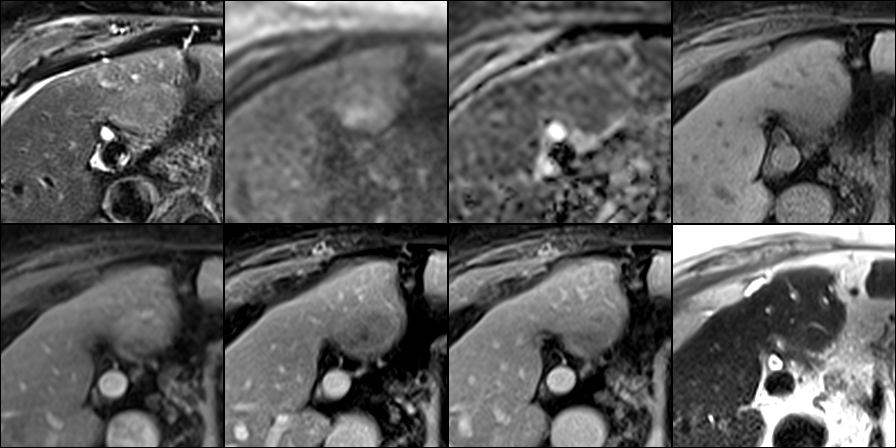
Hepatic MRI with an extracellular gadolinium agent, a panel of eight enlarged axial views of the same region.
Top row, left to right: fat-suppressed T2; high-b DWI; ADC map; pre-contrast T1. Bottom row: arterial phase; portal venous phase; delayed phase; T2 HASTE.
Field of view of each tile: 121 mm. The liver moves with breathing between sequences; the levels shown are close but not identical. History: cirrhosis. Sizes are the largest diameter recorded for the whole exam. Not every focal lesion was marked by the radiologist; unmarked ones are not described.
There is a 44 mm lesion in segment 4. It is about isointense to the liver on T2. It is mildly hyperintense on high b-value diffusion. It can be seen on the ADC map. It has low signal on pre-contrast T1. It has nearly the same signal as the liver in the arterial phase. It is darker than the liver in the portal venous phase (washout). It is darker than the liver in the delayed phase (washout). An enhancing capsule was recorded for this lesion. Arterial phase hyperenhancement was recorded for this lesion but is not obvious on these views.
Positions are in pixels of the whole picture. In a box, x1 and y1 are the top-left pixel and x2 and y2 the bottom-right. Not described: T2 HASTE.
On the delayed phase tile, the lesion lies within x1=565 y1=312 x2=614 y2=355. On the fat-suppressed T2 tile, the lesion lies within x1=112 y1=83 x2=176 y2=129. Major features: arterial phase hyperenhancement, washout and an enhancing capsule. Further features on the exam: fat in the lesion. LI-RADS LR-5. Diagnosed as hepatocellular carcinoma on imaging.